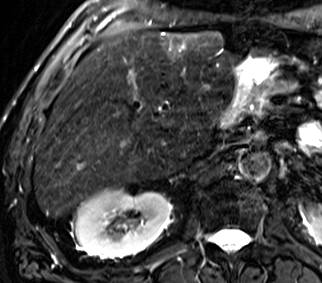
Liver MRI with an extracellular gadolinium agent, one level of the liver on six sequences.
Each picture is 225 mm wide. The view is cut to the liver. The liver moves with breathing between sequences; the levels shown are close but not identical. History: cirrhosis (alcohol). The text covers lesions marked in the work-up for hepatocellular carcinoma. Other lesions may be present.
Image 1: Fat-suppressed T2.
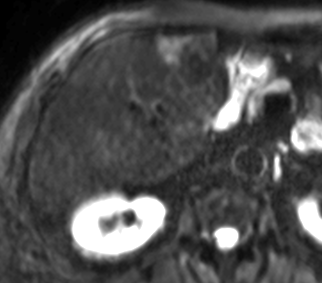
Image 2: DWI at high b-value (b = 600).
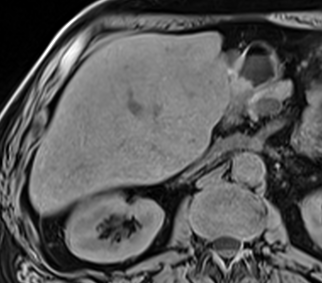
Image 3: Fat-suppressed T1 before contrast.
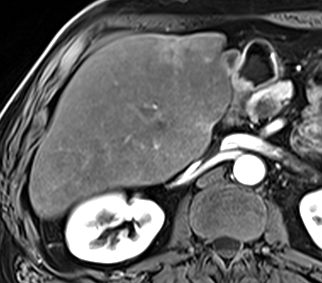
Image 4: Fat-suppressed T1, arterial phase.
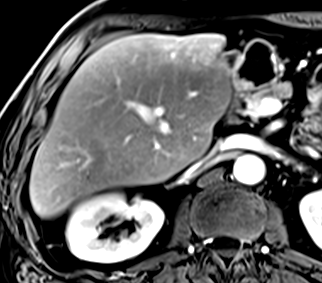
Image 5: Fat-suppressed T1, portal venous phase.
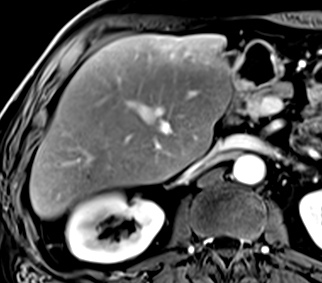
Image 6: Fat-suppressed T1, delayed phase.
Summary: No HCC was found on this exam.